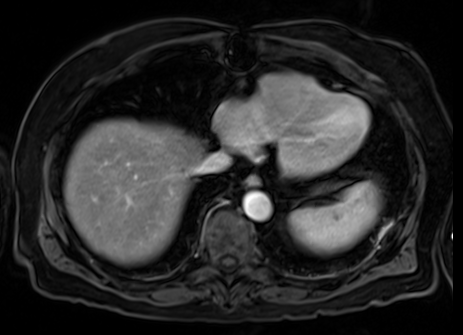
MRI abdomen, liver protocol, axial slice.
T1 fat-sat after contrast, arterial phase.
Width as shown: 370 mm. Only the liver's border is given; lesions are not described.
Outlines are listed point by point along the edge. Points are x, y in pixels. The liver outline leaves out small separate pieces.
The outline of the liver runs through 121,120 134,120 145,123 164,120 176,123 190,130 200,143 195,167 186,187 179,229 165,249 151,260 113,259 100,256 81,236 73,224 65,206 65,173 68,163 79,142 97,123.